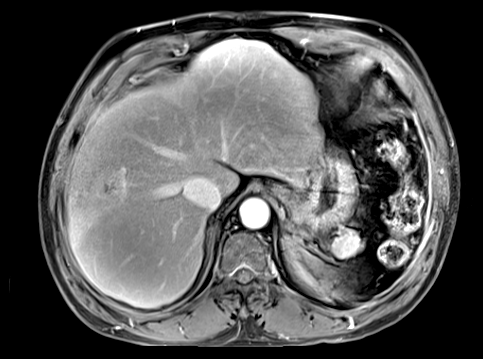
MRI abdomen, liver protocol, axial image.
T1 fat-sat after contrast, portal venous phase.
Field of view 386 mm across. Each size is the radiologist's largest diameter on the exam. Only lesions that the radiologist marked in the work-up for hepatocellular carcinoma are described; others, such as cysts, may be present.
{"findings": "Nodule of 21 mm in segment 8. It is partly darker than the liver in the portal venous phase (subtle washout). The radiologist also recorded an enhancing capsule in the portal venous phase. A mass of 37 mm in segment 8 is seen. It is about isointense to the liver in the portal venous phase. An enhancing capsule in the portal venous phase was recorded for this lesion. Washout in the portal venous phase was recorded for this lesion and is subtle at most on this image.",
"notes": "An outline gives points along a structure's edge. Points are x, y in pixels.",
"position": "The outline of the 21 mm nodule in segment 8 runs through 87,188 93,195 93,206 88,211 82,211 74,206 72,202 72,194 77,190. Outline of the 37 mm mass in segment 8: 107,169 115,169 124,176 125,198 123,205 116,211 110,210 98,202 94,195 93,184.", "impression": "Whole exam. The 21 mm nodule in segment 8: LR-5, HCC by imaging. The 37 mm mass in segment 8: LR-5, biopsy-proven HCC."}